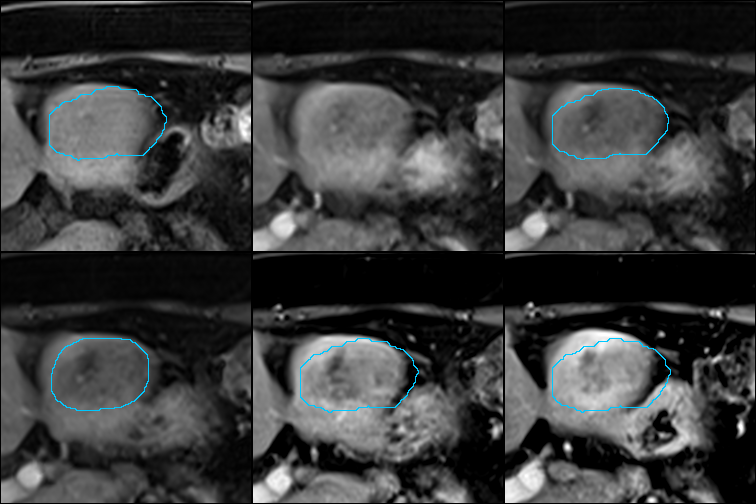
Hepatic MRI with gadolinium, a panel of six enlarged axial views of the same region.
Tiles from left to right. Upper row: pre-contrast T1; first of three arterial acquisitions; arterial phase, second of three in one breath-hold. Lower row: arterial phase, third of three in one breath-hold; portal venous phase; delayed phase.
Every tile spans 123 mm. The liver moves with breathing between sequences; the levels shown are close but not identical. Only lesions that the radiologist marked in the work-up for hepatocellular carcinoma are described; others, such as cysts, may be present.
Findings: A 62 mm observation in segments 2 and 3 is seen. It has low signal on pre-contrast T1. It is darker than the liver in the arterial phase. It is darker than the liver in the arterial phase. It is darker than the liver in the portal venous phase (washout). It is about isointense to the liver in the delayed phase and has an enhancing capsule. The radiologist also recorded arterial phase hyperenhancement, which is hard to see on these views.
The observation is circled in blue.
Summary: Observation of 62 mm in segments 2 and 3. Major LI-RADS features recorded: arterial phase hyperenhancement, washout and an enhancing capsule. Further features on the exam: mosaic architecture and necrosis. LR-5 (definitely HCC). HCC by imaging criteria.